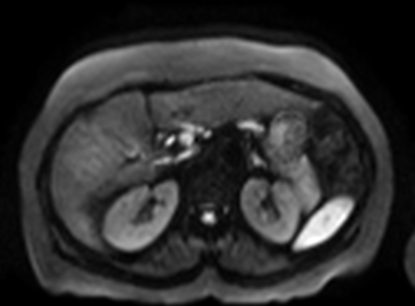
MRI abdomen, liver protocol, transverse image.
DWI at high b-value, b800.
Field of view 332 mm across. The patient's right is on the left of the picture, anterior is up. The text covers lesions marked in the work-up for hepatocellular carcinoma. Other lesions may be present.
Description: A mass of 47 mm in segment 5 is seen. It is mildly hyperintense on high b-value diffusion. It is cut away from its widest part here.
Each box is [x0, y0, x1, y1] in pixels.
The mass lies within [72, 154, 101, 180].